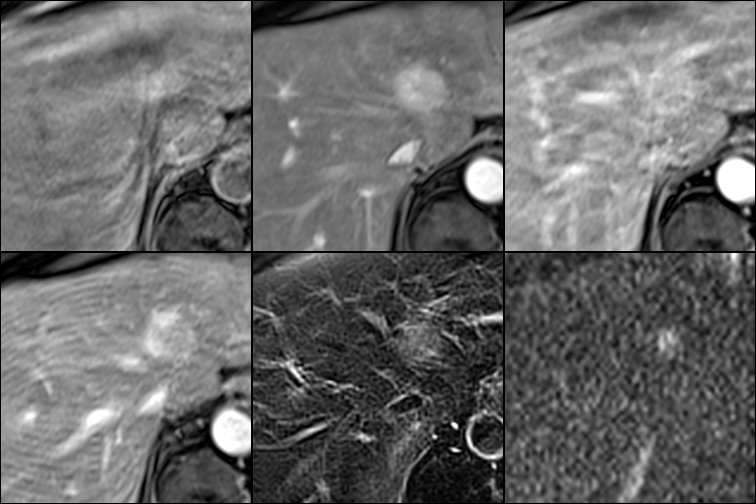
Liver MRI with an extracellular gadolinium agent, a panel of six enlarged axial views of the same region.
Tiles from left to right. Upper row: pre-contrast T1; arterial phase; portal venous phase. Lower row: delayed phase; fat-suppressed T2; high-b DWI.
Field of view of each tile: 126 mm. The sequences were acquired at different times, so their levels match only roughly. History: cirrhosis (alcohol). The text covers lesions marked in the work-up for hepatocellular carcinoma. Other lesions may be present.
{"findings": "This image shows a lesion in segments 2 and 4. It has high signal on pre-contrast T1. It is hyperenhancing in the arterial phase. It is brighter than the liver in the portal venous phase. It is brighter than the liver in the delayed phase. It is mildly hyperintense on T2. The radiologist also recorded an enhancing capsule. Washout was recorded for this lesion but is not obvious on these views.",
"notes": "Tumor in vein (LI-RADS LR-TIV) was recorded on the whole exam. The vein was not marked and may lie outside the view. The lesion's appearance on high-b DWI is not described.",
"impression": "Lesion in segments 2 and 4. Biopsy: well differentiated hepatocellular carcinoma."}